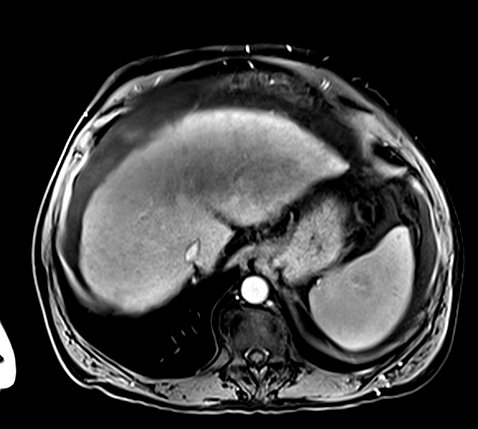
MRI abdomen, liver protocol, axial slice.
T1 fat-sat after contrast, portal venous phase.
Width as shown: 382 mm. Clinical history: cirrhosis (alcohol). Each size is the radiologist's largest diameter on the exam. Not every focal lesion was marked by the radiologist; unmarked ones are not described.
FINDINGS: 15 mm segment VII lesion. It has nearly the same signal as the liver in the portal venous phase.
Summary: Reading of the full exam: LR-5 (definitely HCC). Biopsy showed moderately differentiated hepatocellular carcinoma.